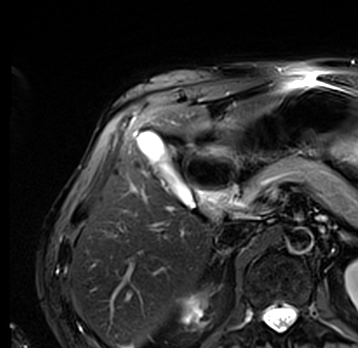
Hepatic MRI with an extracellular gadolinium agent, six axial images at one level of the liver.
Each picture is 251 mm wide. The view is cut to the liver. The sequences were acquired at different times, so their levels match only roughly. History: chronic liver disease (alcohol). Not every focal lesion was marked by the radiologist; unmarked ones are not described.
1. T2 fat-sat.
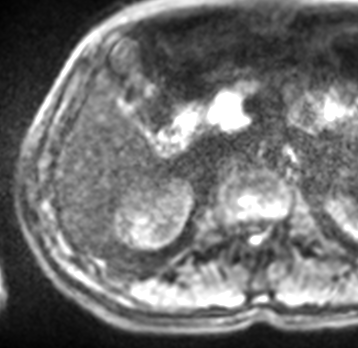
2. Diffusion-weighted, high b-value (b = 800).
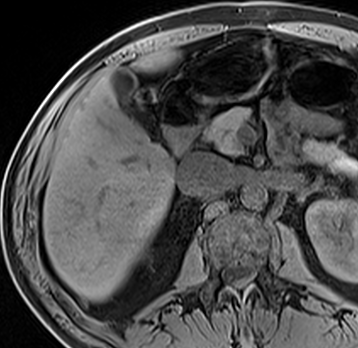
3. Pre-contrast T1 with fat suppression.
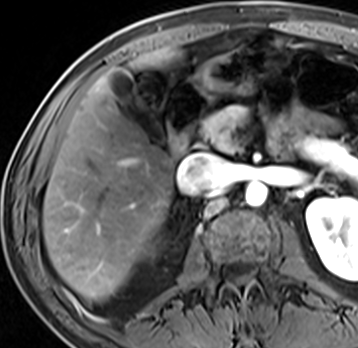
4. Fat-suppressed T1, arterial phase.
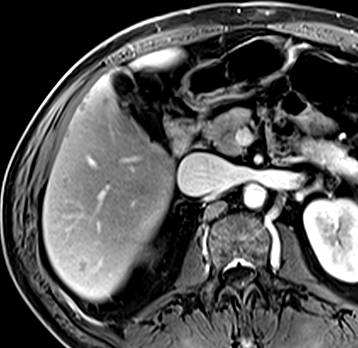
5. Fat-suppressed T1, portal venous phase.
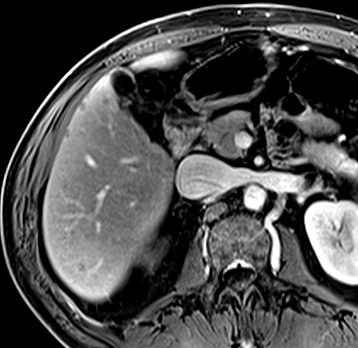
6. Delayed phase T1 with fat suppression.
This patient had no HCC.